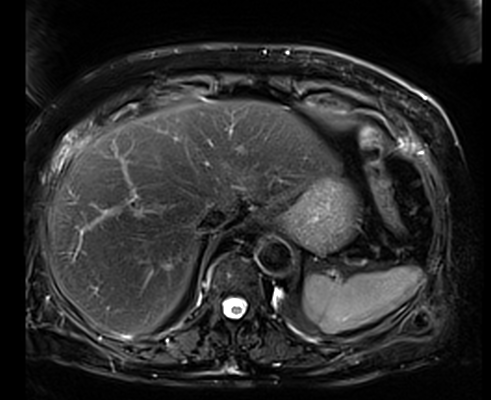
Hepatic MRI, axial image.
T2 with fat suppression.
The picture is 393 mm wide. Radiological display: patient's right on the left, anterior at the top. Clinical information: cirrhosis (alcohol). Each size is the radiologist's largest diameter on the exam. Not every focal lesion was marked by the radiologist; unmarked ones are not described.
- Findings: A nodule of 13 mm in segment 8 is seen. It is slightly brighter than the liver on T2.
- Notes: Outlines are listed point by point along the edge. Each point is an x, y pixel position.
- Position: The outline of the nodule runs through 156,200 160,202 160,210 156,210 152,206 152,202.
- Impression: Reading of the full exam: LR-5 (definitely HCC). HCC by imaging criteria.